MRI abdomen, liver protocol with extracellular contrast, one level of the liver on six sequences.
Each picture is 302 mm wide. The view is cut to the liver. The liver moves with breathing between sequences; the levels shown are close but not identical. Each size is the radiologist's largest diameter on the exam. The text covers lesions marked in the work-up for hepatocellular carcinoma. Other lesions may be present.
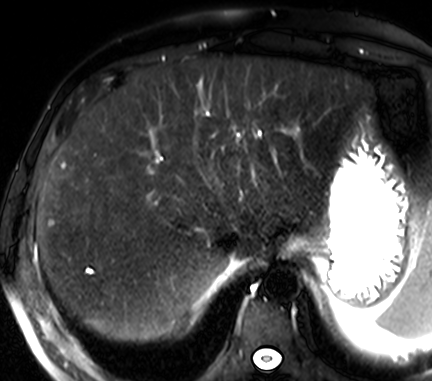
Image 1 of 6: T2 fat-sat. The 17 mm segment 8 lesion has no correlate on T2.
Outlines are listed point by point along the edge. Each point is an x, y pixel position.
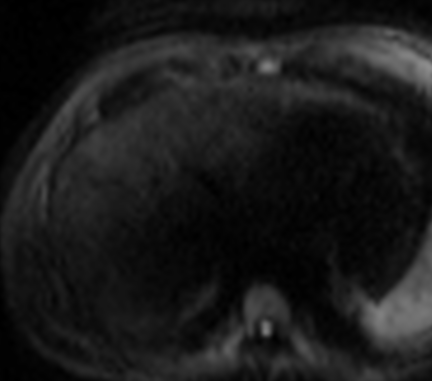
Image 2 of 6: DWI at high b-value, b800. The lesion is not visible on high b-value diffusion.
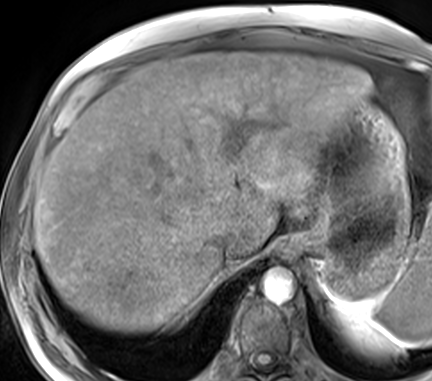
Image 3 of 6: Pre-contrast T1 with fat suppression. The lesion is mildly hyperintense on pre-contrast T1. The outline of the lesion runs through (114, 178) (123, 178) (126, 180) (130, 185) (128, 191) (123, 193) (115, 191) (112, 188) (112, 180).
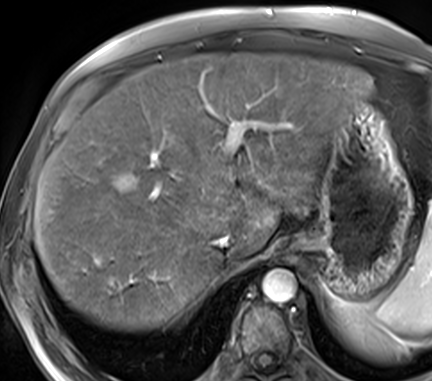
Image 4 of 6: Arterial phase T1 with fat suppression. The lesion enhances more than the liver in the arterial phase. The outline of the lesion runs through (125, 174) (135, 176) (137, 184) (126, 191) (118, 191) (115, 188) (115, 180).
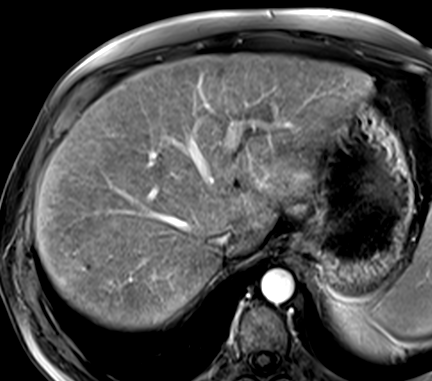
Image 5 of 6: T1 fat-sat after contrast, portal venous phase. The lesion cannot be told from the liver in the portal venous phase.
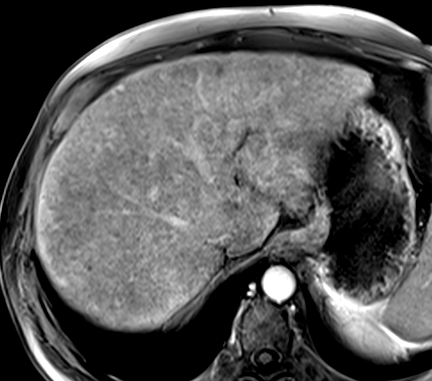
Image 6 of 6: Fat-suppressed T1, delayed phase. The lesion cannot be told from the liver in the delayed phase.
{"impression": "17 mm lesion in segment 8. Major LI-RADS features recorded: arterial phase hyperenhancement. LI-RADS LR-3. Recorded as a presumed dysplastic nodule; not diagnosed as HCC."}